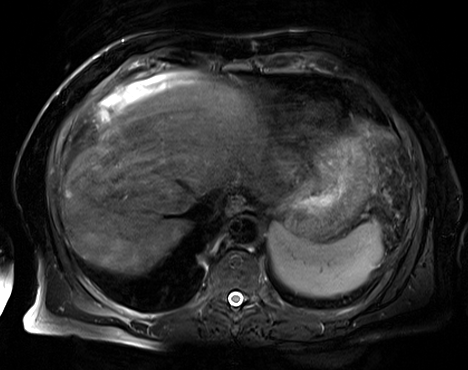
MRI of the liver, axial image.
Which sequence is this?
Fat-suppressed T2.
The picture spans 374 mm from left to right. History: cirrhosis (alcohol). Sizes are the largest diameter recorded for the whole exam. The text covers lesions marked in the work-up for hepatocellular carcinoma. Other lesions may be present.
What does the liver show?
A 12 mm nodule in segment 8 is seen. It is slightly brighter than the liver on T2. It is cut away from its widest part here.
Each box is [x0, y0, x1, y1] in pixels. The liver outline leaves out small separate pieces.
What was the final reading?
On the whole exam it was read as LI-RADS LR-2. Recorded as a hemangioma.
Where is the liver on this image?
Bounding box of the liver: [66, 84, 293, 273].